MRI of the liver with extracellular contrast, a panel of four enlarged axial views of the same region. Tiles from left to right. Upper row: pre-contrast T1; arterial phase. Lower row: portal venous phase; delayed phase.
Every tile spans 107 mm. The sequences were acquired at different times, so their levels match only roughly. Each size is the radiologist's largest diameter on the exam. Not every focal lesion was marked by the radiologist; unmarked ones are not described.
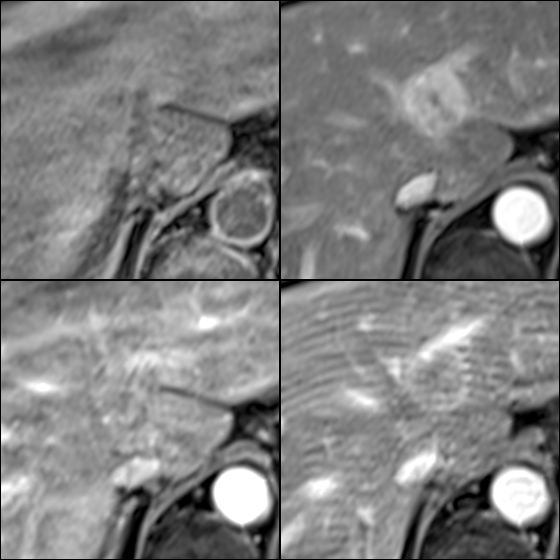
- Findings: A lesion in segments 2 and 4 is seen. It is about isointense to the liver on pre-contrast T1. It shows arterial phase hyperenhancement. It is about isointense to the liver in the portal venous phase. It is about isointense to the liver in the delayed phase. An enhancing capsule was recorded for this lesion. Washout was recorded for this lesion and is subtle at most on these views.
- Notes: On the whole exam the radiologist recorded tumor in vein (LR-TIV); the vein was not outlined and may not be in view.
- Impression: Lesion in segments 2 and 4. Tissue diagnosis: well differentiated HCC.